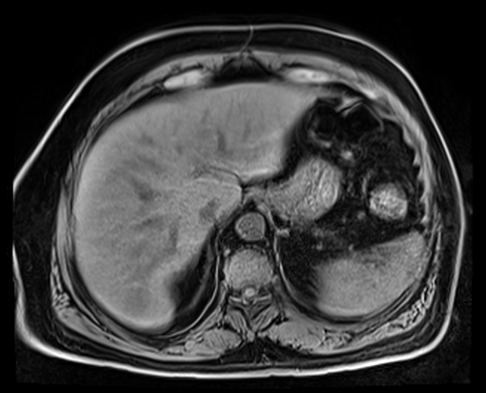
MRI of the liver, axial image.
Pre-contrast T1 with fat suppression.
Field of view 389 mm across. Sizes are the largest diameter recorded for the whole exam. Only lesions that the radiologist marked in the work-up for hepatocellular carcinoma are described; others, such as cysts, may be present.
Findings: A 50 mm lesion in segments VI and VII is seen. It is darker than the liver on pre-contrast T1. It is cut away from its widest part here.
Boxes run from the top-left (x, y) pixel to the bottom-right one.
Bounding box of the lesion: (124, 288) to (151, 319).